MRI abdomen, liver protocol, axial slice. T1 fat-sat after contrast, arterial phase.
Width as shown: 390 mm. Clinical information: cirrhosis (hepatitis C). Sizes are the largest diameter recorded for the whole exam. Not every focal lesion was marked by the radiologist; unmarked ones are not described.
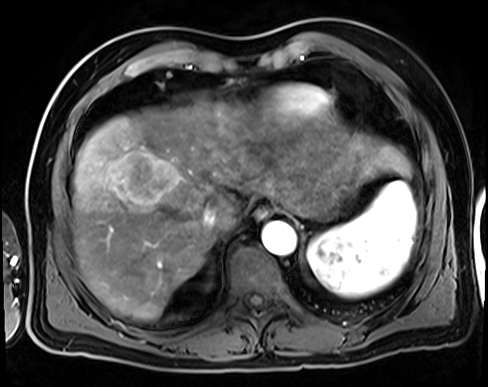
{"findings": "There is a 70 mm segment VIII observation. It enhances more than the liver in the arterial phase.",
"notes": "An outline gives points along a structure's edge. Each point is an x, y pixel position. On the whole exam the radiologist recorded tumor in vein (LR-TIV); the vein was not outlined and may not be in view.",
"position": "Outline of the observation: 134,151 152,153 159,160 168,162 178,175 178,180 173,187 149,204 118,198 105,177 105,170 112,160.", "impression": "Recorded diagnosis: HCC."}